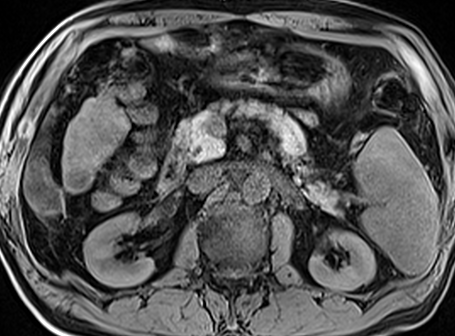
Hepatic MRI with extracellular contrast, one level of the liver on nine sequences.
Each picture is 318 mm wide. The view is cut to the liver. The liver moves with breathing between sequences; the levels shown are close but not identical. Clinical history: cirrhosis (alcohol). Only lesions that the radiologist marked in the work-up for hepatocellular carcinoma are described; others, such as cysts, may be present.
Image 1 of 9: Unenhanced T1 fat-sat. A lesion of 23 mm in segment 6 is hypointense on pre-contrast T1.
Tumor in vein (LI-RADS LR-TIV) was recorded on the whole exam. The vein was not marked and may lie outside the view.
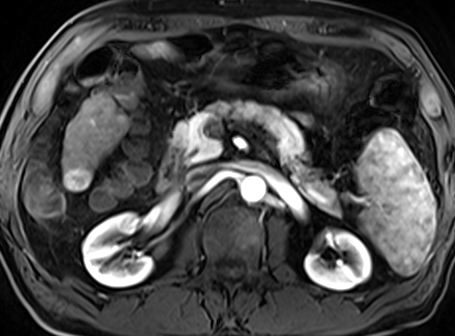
Image 2 of 9: First of three arterial acquisitions.
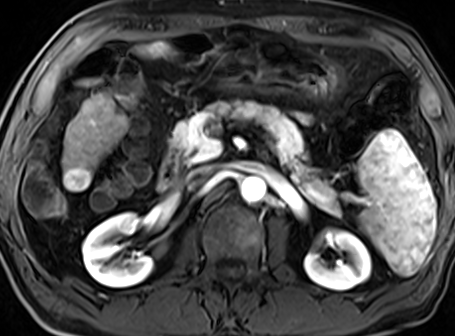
Image 3 of 9: Second of three arterial acquisitions.
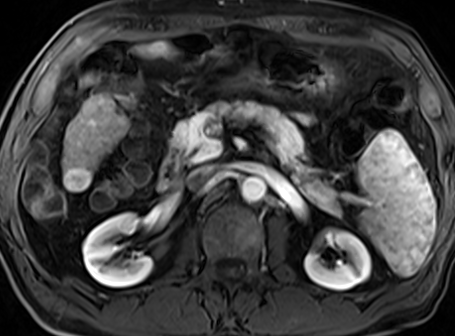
Image 4 of 9: Third of three arterial acquisitions. The lesion enhances more than the liver in the arterial phase.
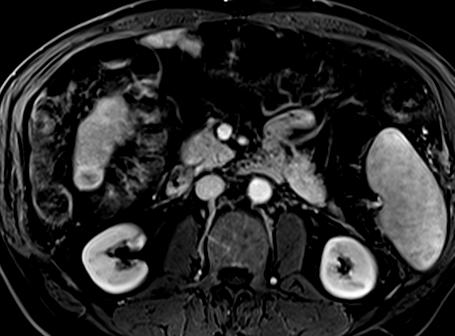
Image 5 of 9: Fat-suppressed T1, portal venous phase. The lesion washes out in the portal venous phase and has an enhancing capsule.
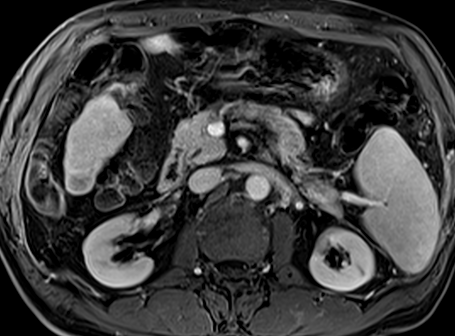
Image 6 of 9: Fat-suppressed T1, delayed phase. The lesion washes out in the delayed phase.
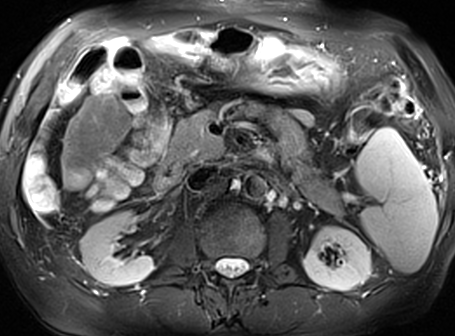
Image 7 of 9: T2 with fat suppression. The lesion is brighter than the liver on T2.
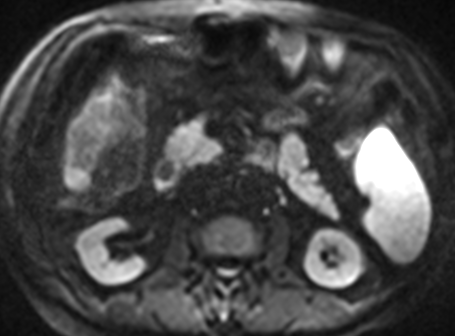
Image 8 of 9: DWI at high b-value (b = 800 s/mm²). The lesion is hyperintense on high b-value diffusion.
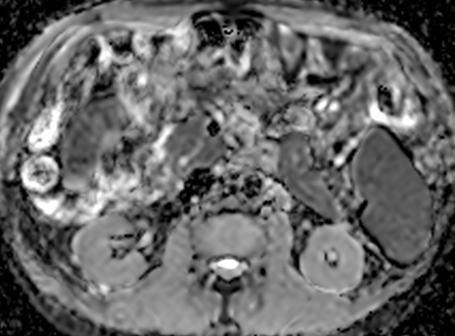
Image 9 of 9: Apparent diffusion coefficient map. The lesion is visible on the ADC map.
Conclusion: 23 mm lesion in segment 6. Recorded as hepatocellular carcinoma.